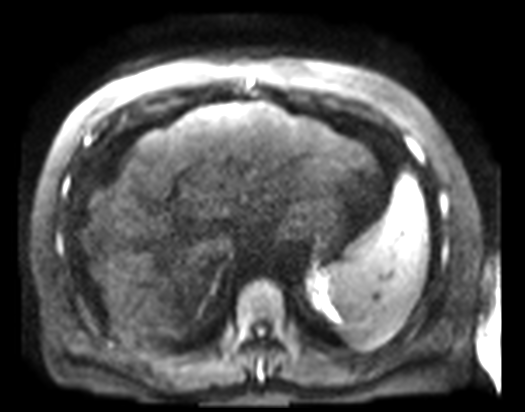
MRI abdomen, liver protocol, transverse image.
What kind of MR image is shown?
DWI at high b-value (b = 800).
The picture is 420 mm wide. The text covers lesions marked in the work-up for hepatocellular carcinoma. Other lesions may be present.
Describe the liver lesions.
No hepatocellular carcinoma was diagnosed in this patient. The liver is cirrhotic.